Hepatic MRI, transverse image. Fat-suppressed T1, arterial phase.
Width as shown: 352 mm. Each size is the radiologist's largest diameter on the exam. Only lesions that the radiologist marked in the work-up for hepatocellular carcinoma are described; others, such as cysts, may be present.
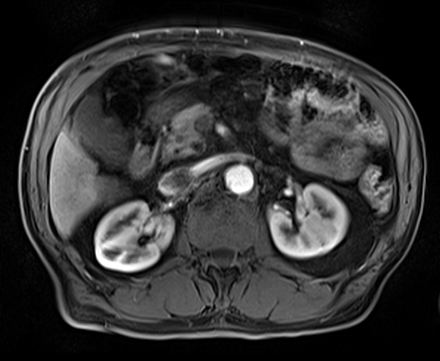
FINDINGS: 30 mm lesion in segment 5. It has nearly the same signal as the liver in the arterial phase. The radiologist also recorded arterial phase hyperenhancement, which is hard to see on this image.
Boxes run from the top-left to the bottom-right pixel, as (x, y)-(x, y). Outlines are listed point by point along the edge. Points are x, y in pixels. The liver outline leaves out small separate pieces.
The lesion lies within (77, 173)-(97, 206).
Summary: On the whole exam it was read as LR-5 (definitely HCC). Diagnosed as hepatocellular carcinoma on imaging.
The outline of the liver runs through (65, 132) (74, 142) (77, 143) (77, 148) (82, 156) (94, 165) (92, 173) (103, 181) (110, 190) (104, 199) (87, 211) (83, 212) (80, 217) (76, 219) (67, 234) (63, 234) (57, 221) (54, 212) (53, 200) (54, 159) (60, 137).